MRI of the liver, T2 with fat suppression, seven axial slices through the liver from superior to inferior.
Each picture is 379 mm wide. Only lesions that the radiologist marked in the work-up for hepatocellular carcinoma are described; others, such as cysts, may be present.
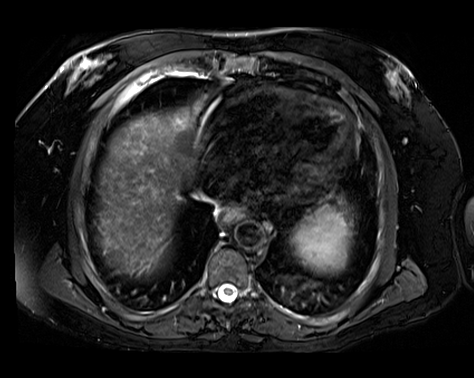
1.
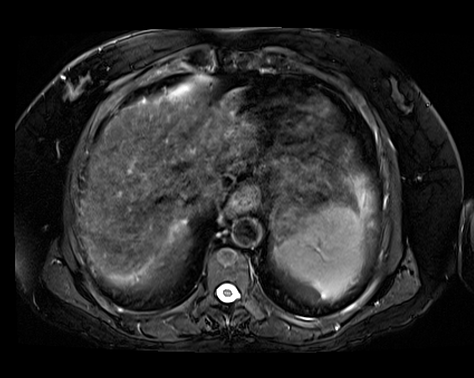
2.
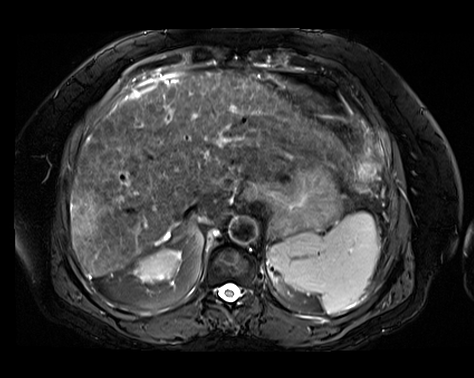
3. A 63 mm mass in segments 5, 6, 7 and 8 is hyperintense on T2.
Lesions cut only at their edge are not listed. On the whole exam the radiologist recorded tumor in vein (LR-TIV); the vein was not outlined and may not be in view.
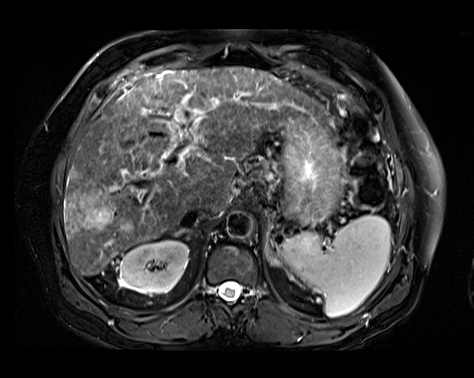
4. The mass is seen again.
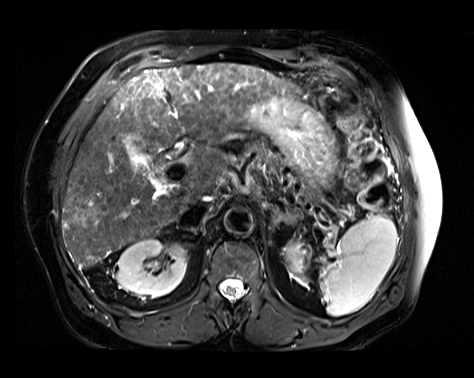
5.
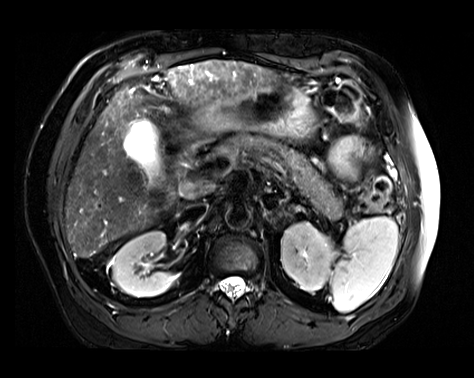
6.
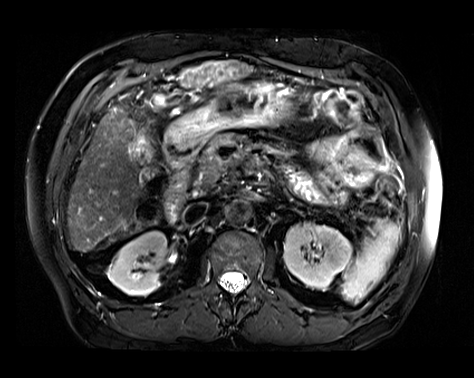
7.
Impression: Marked on the whole exam (one): 63 mm mass in segments 5, 6, 7 and 8, biopsy-proven HCC. The liver is cirrhotic. The radiologist recorded extensive cirrhotic distortion, a nodular contour and varices as a sign of portal hypertension.